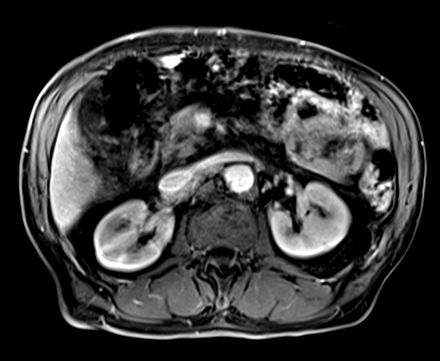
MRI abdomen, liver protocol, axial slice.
T1 fat-sat after contrast, portal venous phase.
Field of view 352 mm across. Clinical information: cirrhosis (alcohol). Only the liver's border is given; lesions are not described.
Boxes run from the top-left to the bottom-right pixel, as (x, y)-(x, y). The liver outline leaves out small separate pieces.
Bounding box of the liver: (52, 81)-(144, 231). Another part of it: (132, 57)-(163, 71).